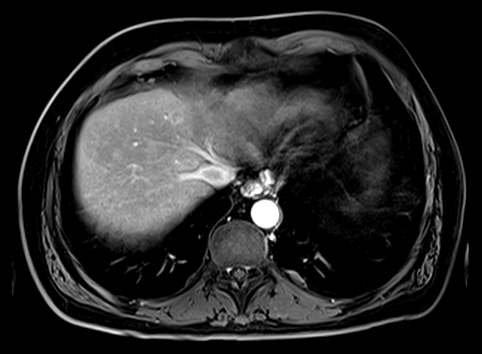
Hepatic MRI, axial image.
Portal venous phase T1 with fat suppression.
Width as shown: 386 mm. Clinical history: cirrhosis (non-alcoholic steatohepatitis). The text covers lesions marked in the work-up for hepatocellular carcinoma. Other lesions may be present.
- Findings: There is a lesion of 9 mm in segment VIII. It shows no washout in the portal venous phase and has no enhancing capsule. This image shows a 12 mm segment IV lesion. It is about isointense to the liver in the portal venous phase and has an enhancing capsule. Washout in the portal venous phase was recorded for this lesion and is subtle at most on this image.
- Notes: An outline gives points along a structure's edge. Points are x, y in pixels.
- Position: The outline of the lesion in segment VIII runs through 114,151 120,151 121,155 119,159 114,157. The outline of the lesion in segment IV runs through 175,110 180,111 183,118 179,122 172,123 169,116 171,112.
- Impression: Whole exam. The lesion in segment VIII: LR-3, presumed dysplastic nodule. The lesion in segment IV: LR-5, HCC by imaging.